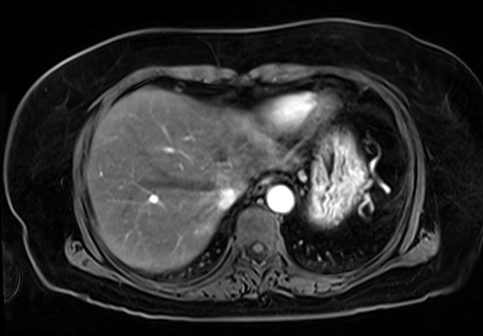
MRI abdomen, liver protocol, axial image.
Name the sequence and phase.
Fat-suppressed T1, arterial phase.
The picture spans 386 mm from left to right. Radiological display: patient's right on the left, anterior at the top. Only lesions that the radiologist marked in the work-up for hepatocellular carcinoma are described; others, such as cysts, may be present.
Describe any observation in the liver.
No HCC was found on this exam. Chronic liver disease without cirrhosis.
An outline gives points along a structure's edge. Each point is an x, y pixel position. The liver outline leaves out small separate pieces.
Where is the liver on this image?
The liver's border passes through 140,90 170,93 204,107 222,112 231,112 239,116 249,118 258,130 273,144 303,161 295,168 259,170 255,176 249,176 247,178 243,189 238,195 230,186 224,184 221,185 219,187 220,197 217,201 217,205 222,210 222,213 214,229 192,257 175,267 146,269 116,254 111,250 103,236 102,225 92,205 90,192 90,169 93,147 99,129 106,115 114,106.